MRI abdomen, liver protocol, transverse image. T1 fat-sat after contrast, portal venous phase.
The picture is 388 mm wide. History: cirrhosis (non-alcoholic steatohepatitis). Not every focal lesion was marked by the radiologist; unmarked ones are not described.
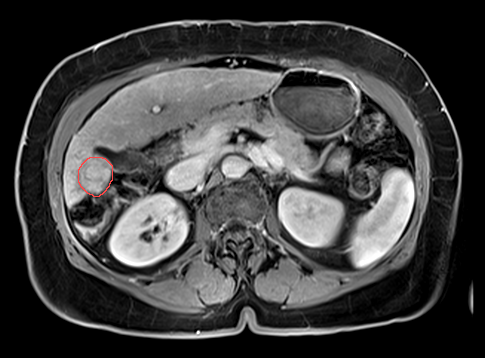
This image shows a 3.0 cm mass in segment V. It shows no washout in the portal venous phase.
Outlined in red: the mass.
Reading of the full exam: LI-RADS category LR-5 (definitely HCC). Biopsy showed well differentiated hepatocellular carcinoma.